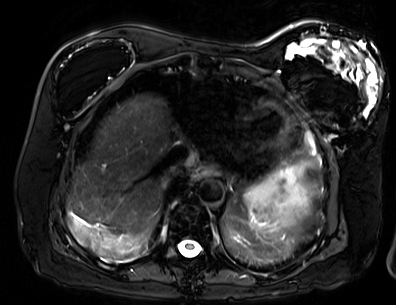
MRI abdomen, liver protocol, fat-suppressed T2, seven axial slices through the liver from superior to inferior.
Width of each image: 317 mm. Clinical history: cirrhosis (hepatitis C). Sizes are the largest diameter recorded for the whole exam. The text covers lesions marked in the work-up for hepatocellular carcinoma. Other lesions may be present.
Image 1
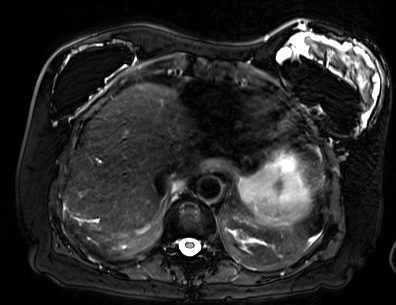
Image 2
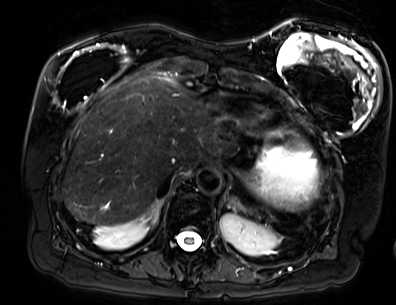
Image 3
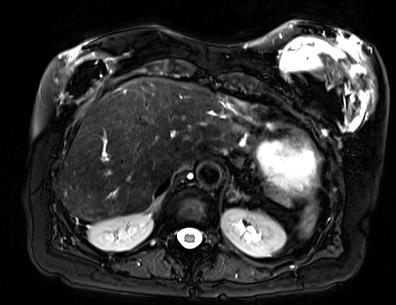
Image 4
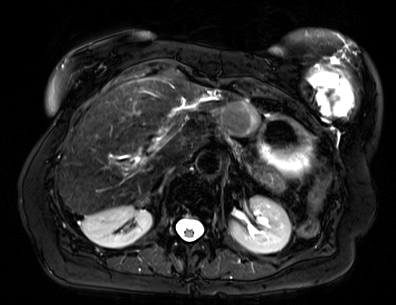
Image 5: A 32 mm mass in the liver is mildly hyperintense on T2.
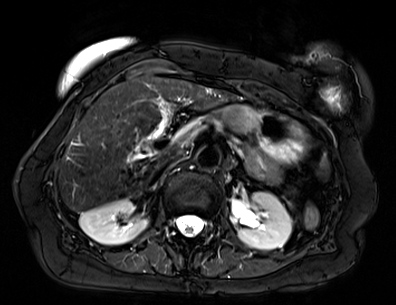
Image 6: The mass is seen again.
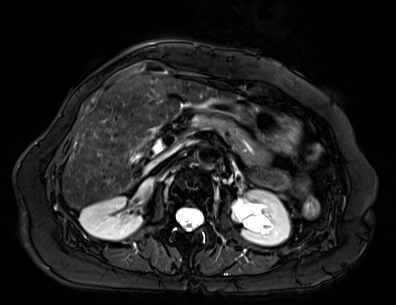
Image 7
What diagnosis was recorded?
Marked on the whole exam (one): mass of 32 mm in the liver, LR-5, biopsy-proven HCC. Single tumor, early stage by the Barcelona criteria. Background liver as recorded for the exam: mild cirrhotic distortion.